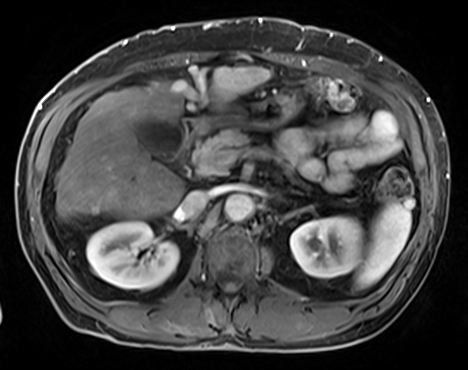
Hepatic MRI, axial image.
Fat-suppressed T1, arterial phase.
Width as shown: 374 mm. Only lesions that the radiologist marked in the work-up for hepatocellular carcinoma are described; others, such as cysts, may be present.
- Findings: Nodule of 10 mm in segment 6. It is brighter than the liver in the arterial phase.
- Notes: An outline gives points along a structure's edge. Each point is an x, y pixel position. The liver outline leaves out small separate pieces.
- Position: Outline of the nodule: 96,207 98,207 100,210 99,213 94,216 92,215 92,210.
- Impression: Reading of the full exam: LR-2, probably benign. Final label: hemangioma.
The outline of the liver runs through 167,80 171,81 169,84 171,91 181,98 180,112 175,121 170,121 164,117 143,119 135,125 132,131 132,139 139,147 147,151 148,158 152,162 160,164 185,182 185,192 178,200 178,203 166,212 150,218 141,217 118,219 107,213 95,217 85,217 74,213 66,216 60,216 56,209 56,202 59,195 63,173 69,159 70,152 75,143 78,127 85,119 91,107 106,94 116,94 128,89 138,89 153,83 164,82. A separate part of the liver in this plane: 224,67 229,70 255,67 268,72 268,75 261,81 239,91 233,97 224,101 215,94 212,86 216,69.